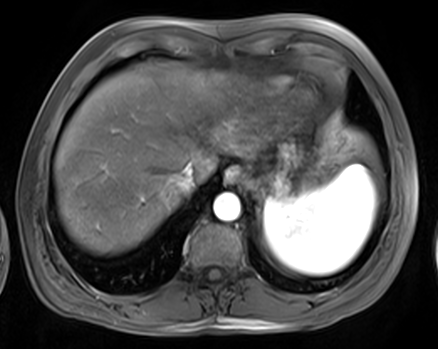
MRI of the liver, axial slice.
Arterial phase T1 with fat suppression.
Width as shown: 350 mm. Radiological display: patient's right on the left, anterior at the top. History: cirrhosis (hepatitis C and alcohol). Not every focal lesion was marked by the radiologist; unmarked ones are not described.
Description: 32 mm segment VII lesion. It enhances more than the liver in the arterial phase.